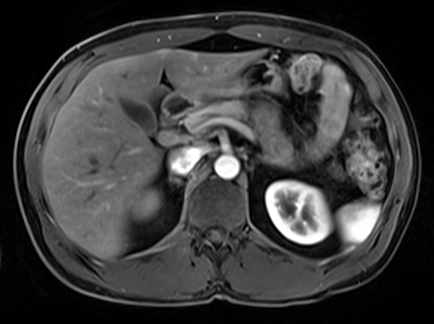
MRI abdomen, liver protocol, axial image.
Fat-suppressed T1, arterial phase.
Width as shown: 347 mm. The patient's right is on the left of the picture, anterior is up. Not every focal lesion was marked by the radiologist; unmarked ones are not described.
IMPRESSION: No hepatocellular carcinoma was diagnosed in this patient. Chronic liver disease without cirrhosis.